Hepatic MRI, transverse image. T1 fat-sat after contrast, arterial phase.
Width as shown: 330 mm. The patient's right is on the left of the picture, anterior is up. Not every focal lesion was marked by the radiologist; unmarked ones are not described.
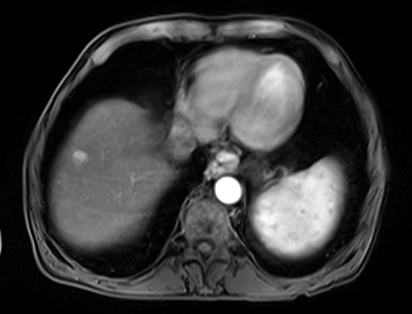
- Findings: Lesion of 12 mm in segment 7. It enhances more than the liver in the arterial phase.
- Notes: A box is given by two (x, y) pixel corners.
- Position: Position of the lesion: (73, 150)-(86, 164).